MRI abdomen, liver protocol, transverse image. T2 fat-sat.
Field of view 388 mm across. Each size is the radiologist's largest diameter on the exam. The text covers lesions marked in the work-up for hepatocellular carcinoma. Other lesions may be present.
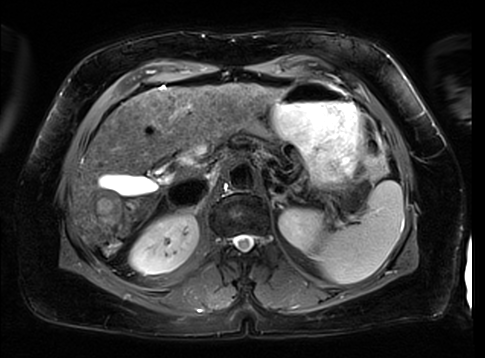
Description: This image shows a lesion of 30 mm in segment 5. It is mildly hyperintense on T2.
Conclusion: Reading of the full exam: LI-RADS category LR-5 (definitely HCC). Biopsy: well differentiated hepatocellular carcinoma.